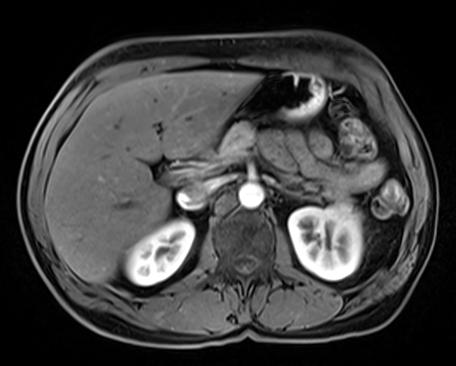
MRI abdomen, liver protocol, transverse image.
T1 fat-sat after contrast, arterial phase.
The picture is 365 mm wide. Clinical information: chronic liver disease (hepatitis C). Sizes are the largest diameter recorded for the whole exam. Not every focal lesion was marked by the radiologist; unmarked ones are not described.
Conclusion: No HCC was found on this exam.
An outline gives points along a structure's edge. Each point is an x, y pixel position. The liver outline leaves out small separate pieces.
The outline of the liver runs through 206,73 236,74 260,78 223,120 215,133 213,141 204,150 192,156 171,157 161,149 155,158 141,157 138,159 144,166 150,181 154,185 163,187 167,190 167,209 165,216 159,223 145,232 123,251 115,269 107,277 101,280 92,280 88,278 73,266 60,248 52,231 47,212 47,195 61,154 77,131 88,108 101,95 124,84 137,80 177,74.